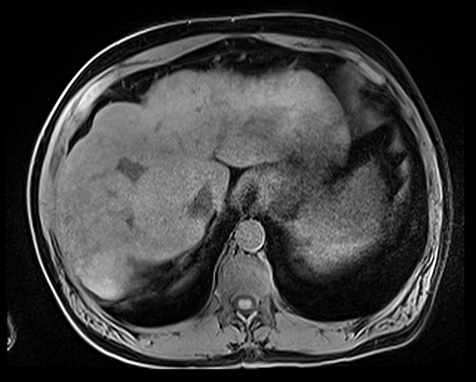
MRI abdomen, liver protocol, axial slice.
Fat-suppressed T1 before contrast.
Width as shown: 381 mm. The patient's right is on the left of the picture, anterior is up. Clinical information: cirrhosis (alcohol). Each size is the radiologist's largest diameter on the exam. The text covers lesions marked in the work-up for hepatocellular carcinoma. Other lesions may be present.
- Findings: There is a 15 mm lesion in segment VIII. It is mildly hyperintense on pre-contrast T1. It is cut away from its widest part here.
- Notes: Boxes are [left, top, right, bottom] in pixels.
- Position: Bounding box of the lesion: [67, 163, 71, 172].